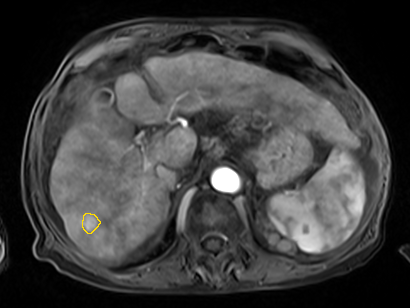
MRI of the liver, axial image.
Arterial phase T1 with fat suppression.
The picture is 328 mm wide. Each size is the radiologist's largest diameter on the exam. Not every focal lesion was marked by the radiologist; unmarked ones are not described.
FINDINGS: There is a 1.3 cm segment VII lesion. It shows arterial phase hyperenhancement.
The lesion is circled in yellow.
IMPRESSION: On the whole exam it was read as LI-RADS category LR-5 (definitely HCC). Biopsy: moderately differentiated hepatocellular carcinoma.